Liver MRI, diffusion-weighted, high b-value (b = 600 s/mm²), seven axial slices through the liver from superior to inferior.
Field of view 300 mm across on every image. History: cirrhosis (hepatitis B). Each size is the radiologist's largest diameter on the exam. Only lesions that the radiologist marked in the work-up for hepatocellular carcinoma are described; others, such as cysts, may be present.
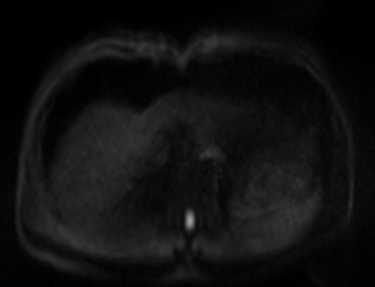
(1/7)
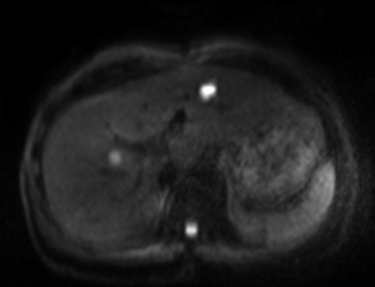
(2/7) A 14 mm nodule in segment V is markedly hyperintense on high b-value diffusion. A nodule of 18 mm in segment II is much brighter than the liver on high b-value diffusion.
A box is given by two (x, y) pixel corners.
The nodule in segment V lies within (110, 150)-(119, 163). Bounding box of the 18 mm nodule in segment II: (197, 82)-(216, 101).
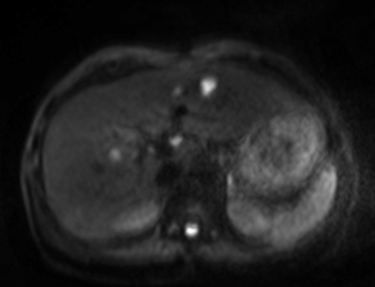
(3/7) The nodule in segment V is seen again. Position of the nodule in segment V: (108, 147)-(121, 162). A nodule of 12 mm in segment II has high signal on high b-value diffusion. Bounding box of the 12 mm nodule in segment II: (174, 85)-(182, 95). The 18 mm nodule in segment II is seen again. Position of the 18 mm nodule in segment II: (199, 77)-(216, 93).
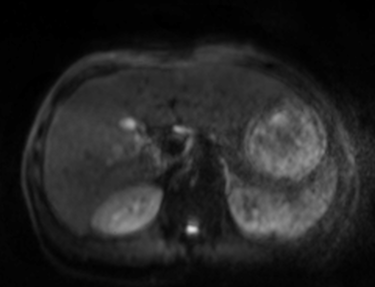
(4/7)
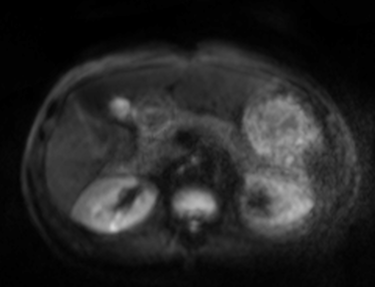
(5/7)
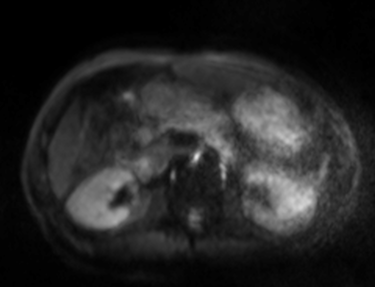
(6/7)
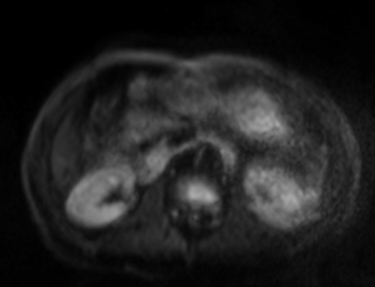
(7/7)
The nodule of 10 mm in segment VII cannot be told from the liver on high b-value diffusion. Marked on the whole exam (four): 18 mm segment II nodule, LR-5, HCC by imaging; 12 mm nodule in segment II, LR-5, HCC by imaging; 10 mm nodule in segment VII, LR-5, HCC by imaging; nodule of 14 mm in segment V, LR-5, HCC by imaging. Recorded pattern: multiple tumors; Barcelona criteria: beyond early stage. The radiologist recorded mild cirrhotic distortion.